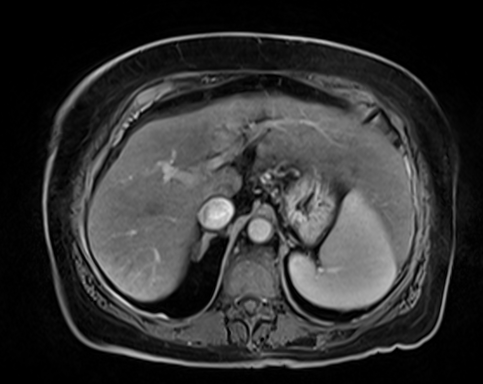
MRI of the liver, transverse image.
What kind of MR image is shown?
Arterial phase T1 with fat suppression.
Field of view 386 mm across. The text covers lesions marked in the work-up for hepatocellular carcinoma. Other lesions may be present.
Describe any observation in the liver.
A 44 mm lesion in segment 4 is seen. It enhances more than the liver in the arterial phase.
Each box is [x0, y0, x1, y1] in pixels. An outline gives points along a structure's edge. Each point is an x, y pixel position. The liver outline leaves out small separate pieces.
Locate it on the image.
The lesion lies within [207, 113, 246, 151].
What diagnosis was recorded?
Reading of the full exam: LR-5, definitely HCC. HCC by imaging criteria.
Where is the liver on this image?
The liver's border passes through 239,100 291,100 298,103 320,107 354,121 361,126 380,134 388,140 396,149 402,161 406,185 409,208 409,241 404,255 400,258 398,256 390,229 384,216 358,184 339,178 317,167 264,161 257,153 257,140 254,136 248,136 241,139 239,149 236,153 223,155 215,162 236,174 239,180 238,186 233,191 218,191 207,194 196,202 192,216 192,230 183,245 182,269 171,289 163,296 152,297 136,296 122,289 103,267 89,239 89,213 106,173 126,150 136,135 146,127 159,122 185,118 217,105.